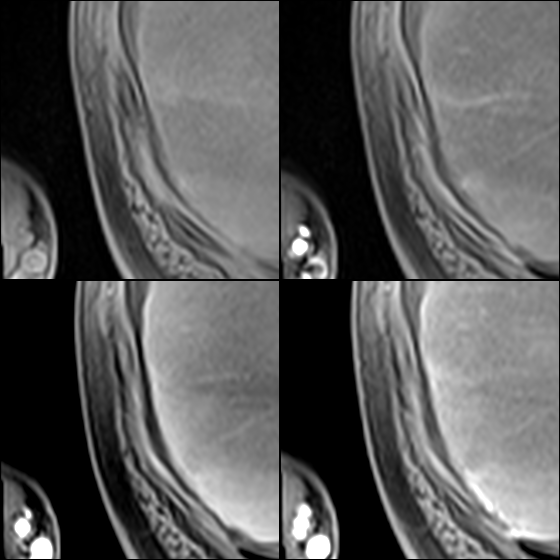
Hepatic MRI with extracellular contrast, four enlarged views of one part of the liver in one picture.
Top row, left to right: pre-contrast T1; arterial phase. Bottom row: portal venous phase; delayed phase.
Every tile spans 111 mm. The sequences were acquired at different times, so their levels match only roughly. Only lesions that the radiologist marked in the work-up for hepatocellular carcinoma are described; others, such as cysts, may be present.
Reading: There is a 1.3 cm observation in segment 7. It shows arterial phase hyperenhancement. It has nearly the same signal as the liver in the portal venous phase and has an enhancing capsule. It is about isointense to the liver in the delayed phase. It is not visible on pre-contrast T1. Washout was recorded for this lesion and is subtle at most on these views.
IMPRESSION: 1.3 cm segment 7 observation. Major LI-RADS features recorded: arterial phase hyperenhancement, washout and an enhancing capsule. LR-5, definitely HCC. HCC by imaging criteria.